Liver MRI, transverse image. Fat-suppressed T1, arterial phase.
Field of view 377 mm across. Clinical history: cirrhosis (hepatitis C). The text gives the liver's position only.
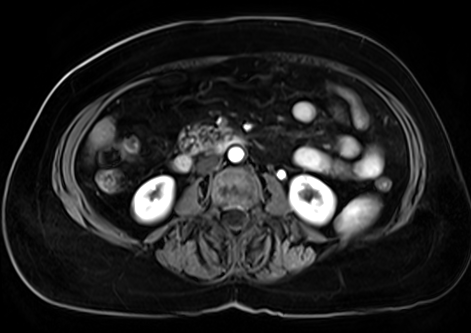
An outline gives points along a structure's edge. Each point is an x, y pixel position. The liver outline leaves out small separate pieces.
Liver outline: 105,119 113,124 112,138 106,146 97,147 92,142 92,135 95,129.